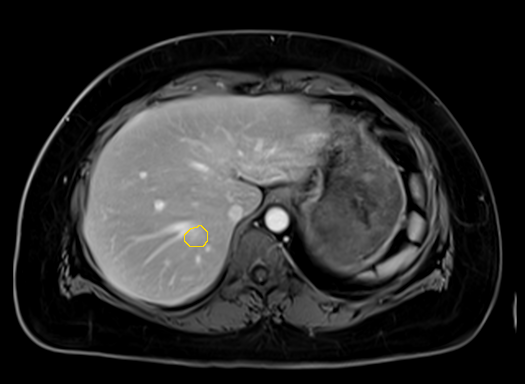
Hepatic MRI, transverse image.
Fat-suppressed T1, delayed phase.
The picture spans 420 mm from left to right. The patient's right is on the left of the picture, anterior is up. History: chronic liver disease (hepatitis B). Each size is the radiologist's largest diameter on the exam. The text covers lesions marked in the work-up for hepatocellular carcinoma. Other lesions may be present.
There is a 2.1 cm nodule in segment 7. It is about isointense to the liver in the delayed phase and shows no capsule. It is cut away from its widest part here. Washout in the delayed phase was recorded for this lesion and is subtle at most on this image.
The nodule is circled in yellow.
On the whole exam it was read as LI-RADS LR-5. Tissue diagnosis: well differentiated HCC.